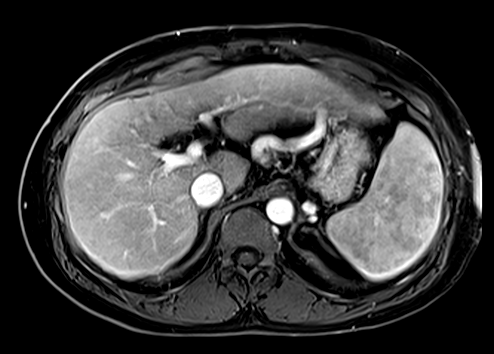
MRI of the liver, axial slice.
Portal venous phase T1 with fat suppression.
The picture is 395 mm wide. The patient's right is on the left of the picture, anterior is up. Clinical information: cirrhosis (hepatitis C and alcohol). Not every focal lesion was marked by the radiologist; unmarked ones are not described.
Reading: An observation of 9 mm in segment 8 is seen. It does not wash out in the portal venous phase and has no enhancing capsule.
IMPRESSION: With all sequences, the radiologist's category is LI-RADS category LR-4 (probably HCC). Recorded as a presumed dysplastic nodule; not diagnosed as HCC.